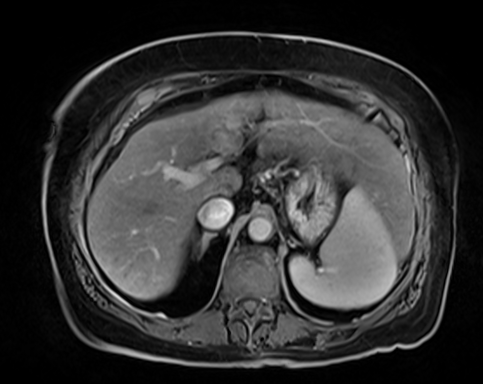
Hepatic MRI, transverse image.
Arterial phase T1 with fat suppression.
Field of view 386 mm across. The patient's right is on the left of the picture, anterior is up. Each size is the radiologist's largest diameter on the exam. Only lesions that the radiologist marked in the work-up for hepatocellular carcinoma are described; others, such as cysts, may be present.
Reading: This image shows a 44 mm lesion in segment IV. It shows arterial phase hyperenhancement.
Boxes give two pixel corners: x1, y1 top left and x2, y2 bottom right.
Bounding box of the lesion: x1=203 y1=108 x2=254 y2=152.
Impression: Reading of the full exam: LI-RADS category LR-5 (definitely HCC). HCC by imaging criteria.